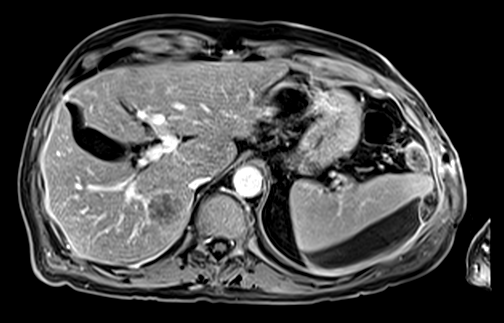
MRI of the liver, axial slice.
Fat-suppressed T1, delayed phase.
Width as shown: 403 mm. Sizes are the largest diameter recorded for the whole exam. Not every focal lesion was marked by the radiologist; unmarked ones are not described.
There is a 35 mm mass in segment 7. It is darker than the liver in the delayed phase (washout). The radiologist also recorded an enhancing capsule in the delayed phase. Reading of the full exam: LI-RADS category LR-5 (definitely HCC). Tissue diagnosis: well differentiated HCC.